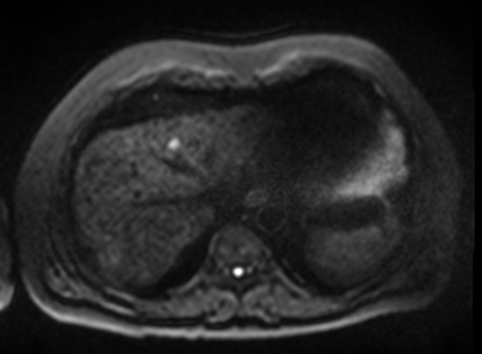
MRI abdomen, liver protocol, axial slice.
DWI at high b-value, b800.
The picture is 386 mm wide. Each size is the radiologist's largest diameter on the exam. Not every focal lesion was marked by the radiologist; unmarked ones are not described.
There is a 12 mm nodule in segment 4. It is much brighter than the liver on high b-value diffusion.
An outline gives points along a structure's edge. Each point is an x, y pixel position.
Outline of the nodule: 173,138 177,138 179,140 179,146 175,150 167,148 167,144. Reading of the full exam: LR-5 (definitely HCC). Diagnosed as hepatocellular carcinoma on imaging.